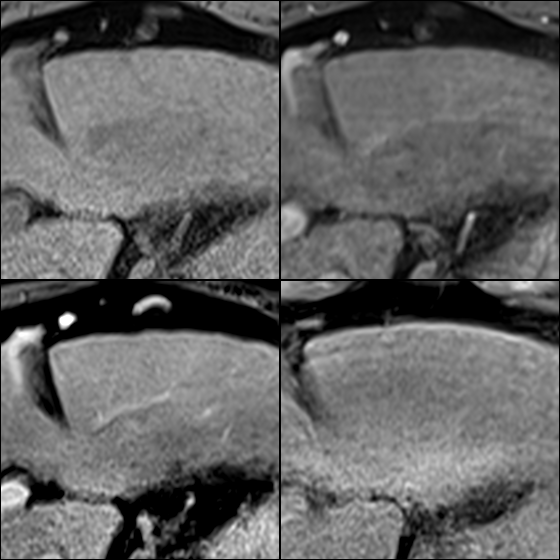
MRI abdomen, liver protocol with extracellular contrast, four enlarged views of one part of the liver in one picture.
Top row, left to right: pre-contrast T1; arterial phase. Bottom row: portal venous phase; delayed phase.
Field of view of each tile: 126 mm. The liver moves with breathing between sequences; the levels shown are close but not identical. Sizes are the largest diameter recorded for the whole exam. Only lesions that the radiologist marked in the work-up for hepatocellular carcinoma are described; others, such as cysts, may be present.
Conclusion: No HCC was found on this exam. The liver is cirrhotic.